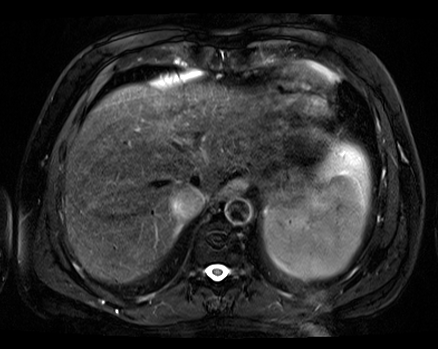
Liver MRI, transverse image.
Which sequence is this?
Fat-suppressed T2.
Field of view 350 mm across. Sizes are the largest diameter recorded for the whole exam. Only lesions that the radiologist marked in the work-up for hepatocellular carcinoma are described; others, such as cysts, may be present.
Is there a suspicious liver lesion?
A 3.2 cm segment 7 lesion is seen. It is brighter than the liver on T2.
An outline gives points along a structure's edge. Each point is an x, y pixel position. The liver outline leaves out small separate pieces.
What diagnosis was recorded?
With all sequences, the radiologist's category is LR-5 (definitely HCC). Biopsy: moderately differentiated hepatocellular carcinoma.
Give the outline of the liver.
Liver outline: (286, 82) (302, 82) (318, 87) (324, 94) (325, 98) (329, 100) (328, 112) (323, 115) (313, 115) (300, 118) (290, 130) (284, 141) (282, 152) (276, 159) (259, 167) (245, 168) (242, 170) (227, 170) (220, 175) (216, 184) (206, 195) (205, 201) (195, 215) (179, 230) (175, 240) (166, 253) (152, 268) (138, 278) (111, 280) (95, 274) (83, 264) (73, 242) (69, 226) (69, 202) (67, 199) (67, 192) (71, 176) (71, 154) (81, 140) (89, 122) (100, 106) (110, 96) (118, 91) (135, 85) (143, 85) (151, 89) (171, 94) (178, 94) (190, 87) (221, 87) (234, 92) (249, 91) (258, 87).